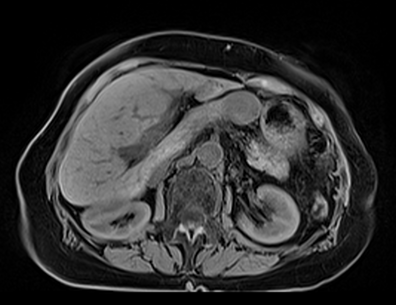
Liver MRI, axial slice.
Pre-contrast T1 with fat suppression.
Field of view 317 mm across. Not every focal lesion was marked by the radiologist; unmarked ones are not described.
Findings: A 32 mm mass in the liver is seen. It is hypointense on pre-contrast T1.
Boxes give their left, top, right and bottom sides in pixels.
Position of the mass: left=222, top=92, right=260, bottom=123.